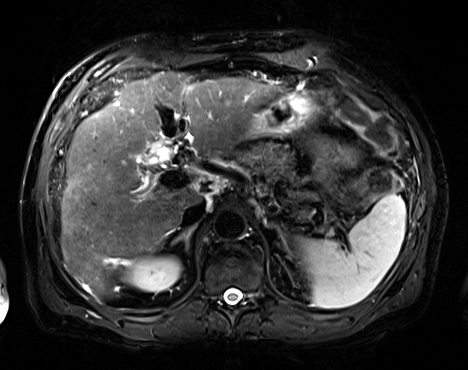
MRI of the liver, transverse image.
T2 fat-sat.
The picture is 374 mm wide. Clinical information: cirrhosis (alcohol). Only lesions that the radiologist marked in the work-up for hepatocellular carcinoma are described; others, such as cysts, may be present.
{"findings": "This image shows a 16 mm segment 3 lesion. It is slightly brighter than the liver on T2.", "impression": "On the whole exam it was read as LR-4, probably HCC. Biopsy: moderately differentiated hepatocellular carcinoma."}